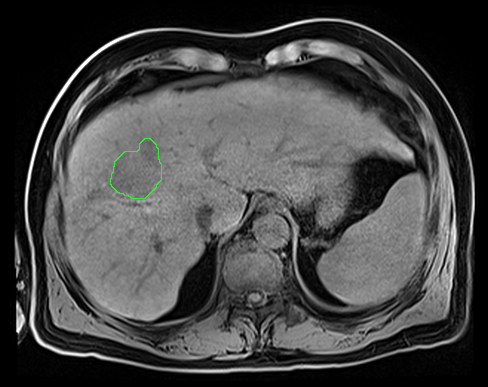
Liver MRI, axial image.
Pre-contrast T1 with fat suppression.
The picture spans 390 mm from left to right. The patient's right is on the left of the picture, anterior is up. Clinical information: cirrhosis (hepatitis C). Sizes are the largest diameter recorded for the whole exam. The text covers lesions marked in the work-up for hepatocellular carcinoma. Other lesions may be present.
Description: This image shows an observation of 70 mm in segment VIII. It is darker than the liver on pre-contrast T1. This slice passes off its center.
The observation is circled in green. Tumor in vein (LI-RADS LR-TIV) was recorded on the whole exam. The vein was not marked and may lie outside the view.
Conclusion: Recorded as hepatocellular carcinoma.